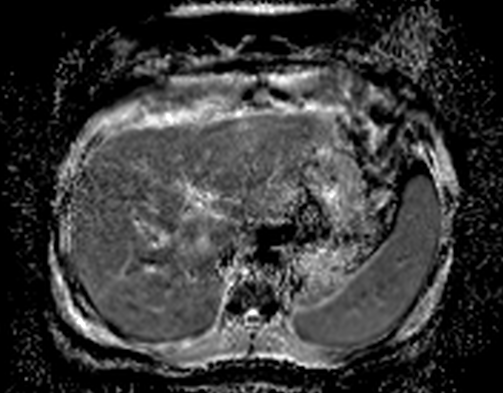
MRI abdomen, liver protocol, axial slice.
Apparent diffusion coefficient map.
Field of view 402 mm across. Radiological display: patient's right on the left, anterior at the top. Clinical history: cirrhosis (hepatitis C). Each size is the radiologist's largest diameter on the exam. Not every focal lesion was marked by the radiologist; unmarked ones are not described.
Description: A 70 mm segment 1 lesion is seen. It is visible on the ADC map. This slice passes off its center.
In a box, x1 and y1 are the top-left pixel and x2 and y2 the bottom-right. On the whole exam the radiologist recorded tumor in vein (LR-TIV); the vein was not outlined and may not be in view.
Position of the lesion: x1=179 y1=218 x2=235 y2=268.